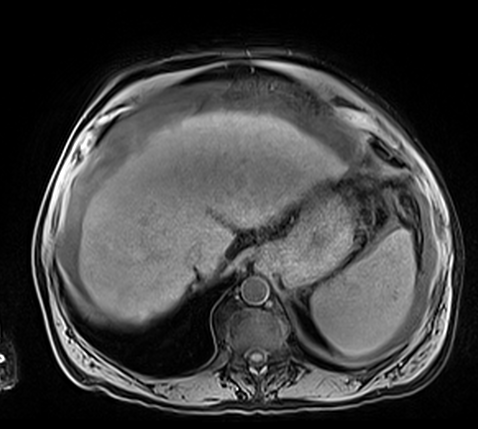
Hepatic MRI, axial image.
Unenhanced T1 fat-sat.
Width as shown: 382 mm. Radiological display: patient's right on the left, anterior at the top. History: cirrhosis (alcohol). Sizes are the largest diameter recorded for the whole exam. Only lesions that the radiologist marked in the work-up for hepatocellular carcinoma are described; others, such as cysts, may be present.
There is a 15 mm segment 7 observation. It has nearly the same signal as the liver on pre-contrast T1. With all sequences, the radiologist's category is LR-5, definitely HCC. Biopsy: moderately differentiated hepatocellular carcinoma.